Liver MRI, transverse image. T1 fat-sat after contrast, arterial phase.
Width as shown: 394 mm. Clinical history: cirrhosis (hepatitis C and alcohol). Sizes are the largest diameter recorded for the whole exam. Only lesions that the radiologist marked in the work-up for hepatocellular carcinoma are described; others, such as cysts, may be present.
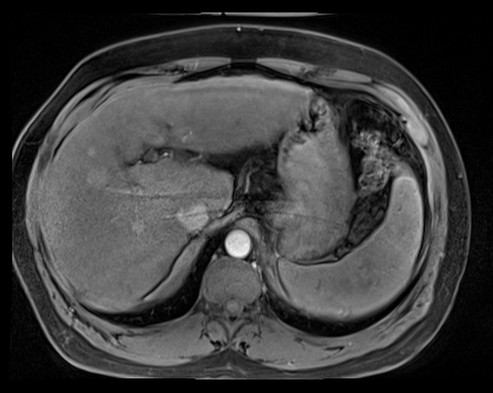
This image shows a nodule in segment 8. It enhances more than the liver in the arterial phase. There is a nodule in segment 5. It enhances more than the liver in the arterial phase. This slice passes off its center. 1.1 cm nodule in segment 6. It enhances more than the liver in the arterial phase.
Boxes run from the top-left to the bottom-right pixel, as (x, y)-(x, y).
Bounding box of the nodule in segment 8: (86, 167)-(109, 193). The nodule in segment 5 lies within (89, 146)-(94, 156). The nodule in segment 6 lies within (133, 221)-(144, 233). Whole exam. The nodule in segment 8: LR-5, HCC by imaging. The nodule in segment 5: LR-3, presumed dysplastic nodule. The nodule in segment 6: LR-3, presumed dysplastic nodule.